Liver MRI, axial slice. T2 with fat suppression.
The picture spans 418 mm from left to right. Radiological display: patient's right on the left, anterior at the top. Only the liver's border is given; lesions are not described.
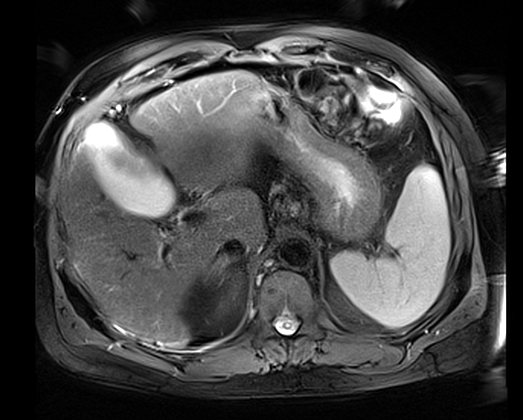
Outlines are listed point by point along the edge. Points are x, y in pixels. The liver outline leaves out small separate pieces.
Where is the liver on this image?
The outline of the liver runs through 81,153 87,158 92,176 103,196 114,207 123,213 140,220 146,220 153,226 158,237 158,255 160,259 166,258 193,230 200,227 207,220 207,205 220,194 235,188 242,188 250,192 258,201 265,233 264,240 260,246 254,248 252,246 247,246 245,242 238,237 230,237 208,259 200,269 196,278 185,290 179,305 182,320 188,328 186,333 176,337 151,336 118,321 102,307 96,299 93,291 79,274 76,267 75,247 73,245 72,231 70,229 69,222 69,194 72,186 73,172. Another part of it: 229,70 238,70 257,77 258,86 260,88 252,158 246,171 238,179 227,184 212,185 198,190 190,190 185,188 169,171 154,139 148,133 142,132 133,124 133,113 142,105 147,104 158,96 177,87 217,73 227,72.